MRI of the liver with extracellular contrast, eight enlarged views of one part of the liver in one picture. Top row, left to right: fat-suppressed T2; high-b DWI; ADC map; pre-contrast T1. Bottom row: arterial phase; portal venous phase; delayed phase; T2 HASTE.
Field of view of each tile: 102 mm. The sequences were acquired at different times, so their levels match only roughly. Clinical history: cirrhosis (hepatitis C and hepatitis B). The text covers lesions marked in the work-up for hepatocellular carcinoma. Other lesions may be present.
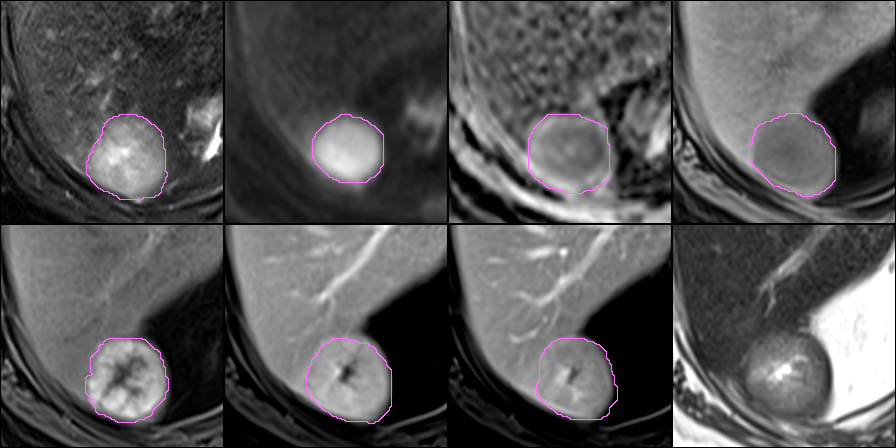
Description: There is a 50 mm lesion in segments VI and VII. It is hyperintense on T2. It is much brighter than the liver on high b-value diffusion. It is visible on the ADC map. It is darker than the liver on pre-contrast T1. It is hyperenhancing in the arterial phase. It remains hyperintense to the liver in the portal venous phase without washout. It shows no washout in the delayed phase. The radiologist also recorded an enhancing capsule.
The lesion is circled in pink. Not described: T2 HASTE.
Conclusion: Lesion of 50 mm in segments VI and VII. Major features: arterial phase hyperenhancement and an enhancing capsule. Further features on the exam: necrosis. LR-5, definitely HCC. Diagnosed as hepatocellular carcinoma on imaging.